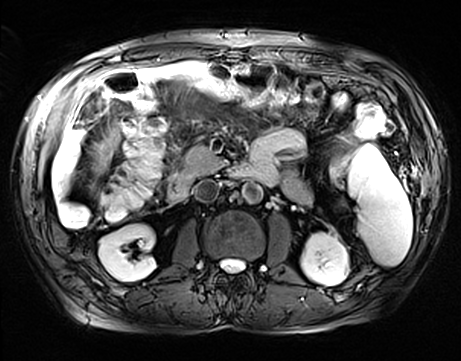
Hepatic MRI, axial image.
T2 with fat suppression.
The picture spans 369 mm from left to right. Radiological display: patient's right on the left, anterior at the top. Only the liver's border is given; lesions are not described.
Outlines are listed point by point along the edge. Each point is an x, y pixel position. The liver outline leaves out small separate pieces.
Liver outline: (113, 129) (119, 129) (120, 139) (108, 158) (104, 172) (98, 174) (94, 170) (94, 166) (99, 156) (99, 147).